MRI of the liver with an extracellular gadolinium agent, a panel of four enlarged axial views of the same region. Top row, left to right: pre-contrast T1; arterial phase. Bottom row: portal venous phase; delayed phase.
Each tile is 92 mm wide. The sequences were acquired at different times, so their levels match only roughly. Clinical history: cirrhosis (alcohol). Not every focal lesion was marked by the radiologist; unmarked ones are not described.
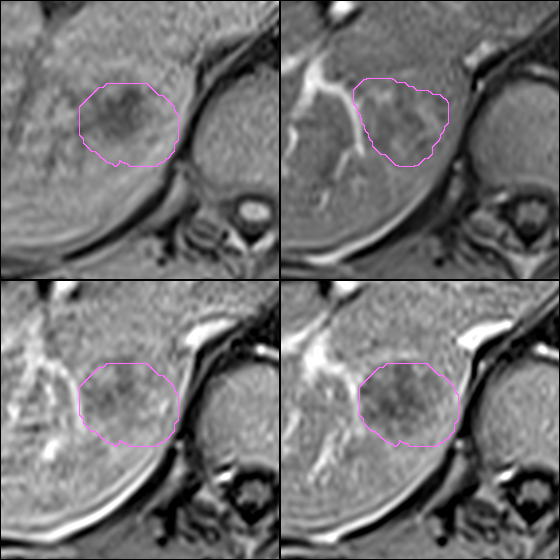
Findings: A 35 mm segment 7 mass is seen. It has low signal on pre-contrast T1. It is hyperenhancing in the arterial phase. It washes out in the portal venous phase. It shows washout in the delayed phase. An enhancing capsule was recorded for this lesion.
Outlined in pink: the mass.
Summary: 35 mm mass in segment 7. Major LI-RADS features recorded: arterial phase hyperenhancement, washout and an enhancing capsule. Further features on the exam: fat in the lesion. LR-5, definitely HCC. Tissue diagnosis: well differentiated HCC.